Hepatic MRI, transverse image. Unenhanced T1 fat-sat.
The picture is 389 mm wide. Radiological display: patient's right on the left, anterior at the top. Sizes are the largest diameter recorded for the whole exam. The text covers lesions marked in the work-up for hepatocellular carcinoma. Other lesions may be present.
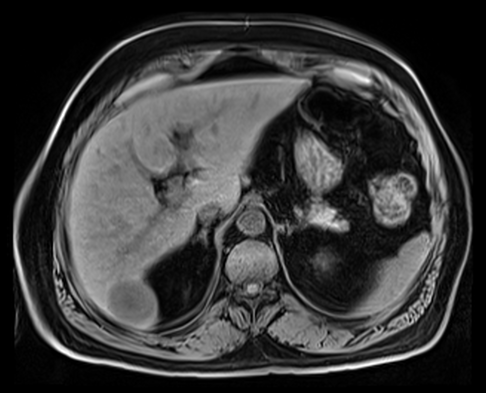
Reading: There is a lesion of 50 mm in segments 6 and 7. It is darker than the liver on pre-contrast T1.
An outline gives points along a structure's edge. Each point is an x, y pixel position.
Outline of the lesion: (119, 277) (139, 279) (156, 297) (157, 309) (154, 322) (145, 327) (136, 327) (134, 324) (120, 321) (112, 314) (111, 309) (106, 305) (106, 292) (112, 280).